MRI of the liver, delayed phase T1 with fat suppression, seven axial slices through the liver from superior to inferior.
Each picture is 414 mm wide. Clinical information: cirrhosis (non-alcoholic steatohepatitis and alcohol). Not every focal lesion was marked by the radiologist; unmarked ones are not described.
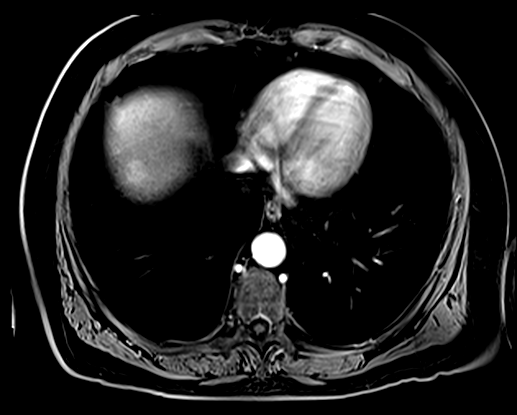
Image 1: A lesion of 1.9 cm in segment VIII is brighter than the liver in the delayed phase and shows no capsule.
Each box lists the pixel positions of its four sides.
Bounding box of the lesion in segment VIII: left=126, top=161, right=147, bottom=181.
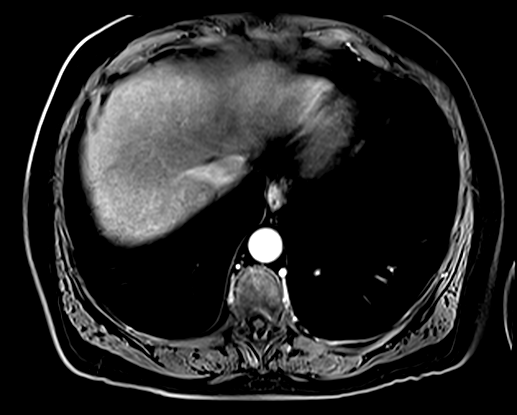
Image 2
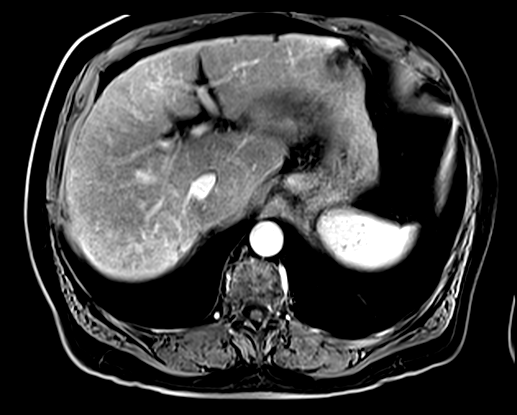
Image 3: A 2.8 cm segment VII lesion is partly darker than the liver in the delayed phase (subtle washout). The 28 mm lesion in segment VII lies within left=156, top=212, right=180, bottom=243.
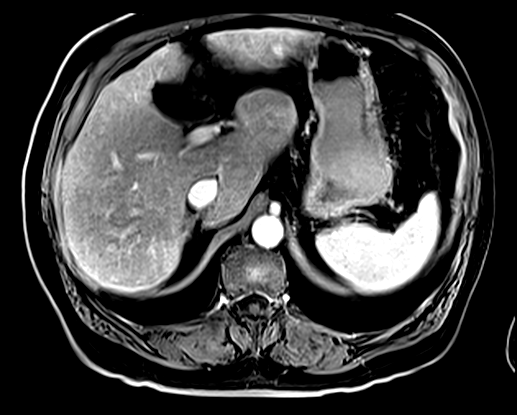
Image 4: A 1.2 cm lesion in segment III is brighter than the liver in the delayed phase and has no enhancing capsule. Position of the lesion in segment III: left=272, top=39, right=281, bottom=56.
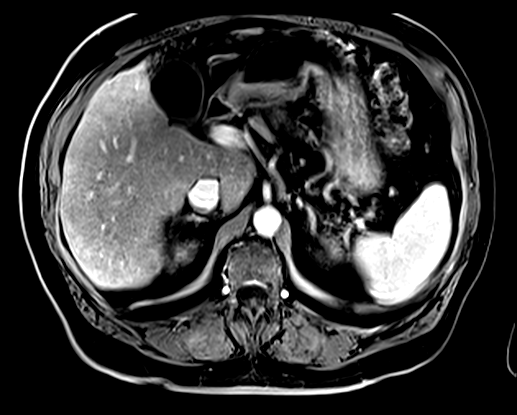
Image 5
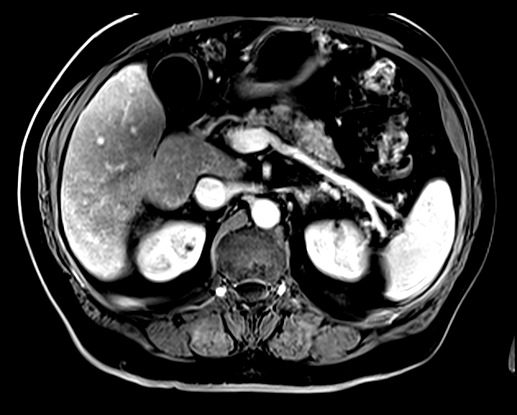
Image 6: A lesion of 1.2 cm in segment VI is about isointense to the liver in the delayed phase and has no enhancing capsule. Bounding box of the lesion in segment VI: left=117, top=207, right=127, bottom=220.
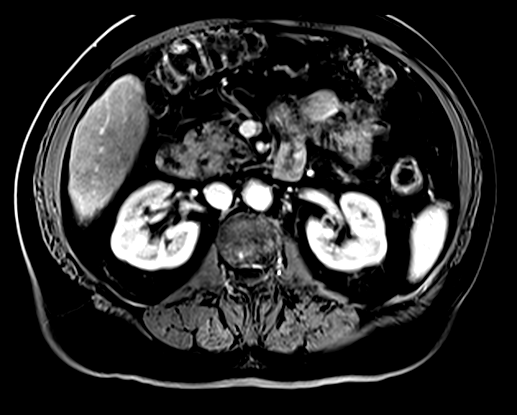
Image 7
{"findings": "The 1.2 cm segment VII lesion is not visible in the delayed phase.", "impression": "Marked on the whole exam (five): lesion of 1.2 cm in segment III, LR-5, HCC by imaging; lesion of 1.2 cm in segment VII, LR-3, presumed dysplastic nodule; lesion of 2.8 cm in segment VII, LR-5, biopsy-proven HCC; lesion of 1.2 cm in segment VI, LR-5, HCC by imaging; 1.9 cm lesion in segment VIII, LR-4, presumed dysplastic nodule. Multiple tumors, beyond early stage by the Barcelona criteria. Background liver as recorded for the exam: extensive cirrhotic distortion and varices as a sign of portal hypertension."}